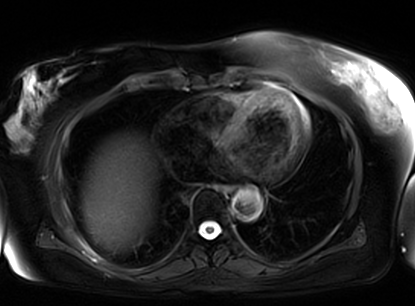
MRI abdomen, liver protocol, transverse image.
Fat-suppressed T2.
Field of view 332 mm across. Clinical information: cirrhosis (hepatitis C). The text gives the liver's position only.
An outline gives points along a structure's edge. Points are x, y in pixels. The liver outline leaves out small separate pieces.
The liver's border passes through 124,139 136,139 145,147 151,163 151,182 149,185 148,217 146,219 145,226 139,237 129,247 121,250 119,248 111,248 104,244 89,229 85,218 85,208 83,206 83,189 85,187 89,170 97,156 110,144.